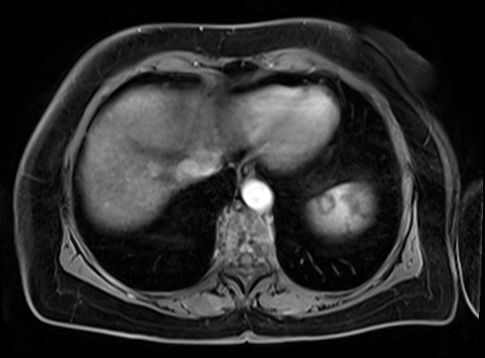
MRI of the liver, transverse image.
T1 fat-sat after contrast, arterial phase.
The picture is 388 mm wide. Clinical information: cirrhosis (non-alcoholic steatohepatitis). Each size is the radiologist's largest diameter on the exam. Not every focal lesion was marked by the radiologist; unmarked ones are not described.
- Findings: This image shows a 13 mm lesion in segment 8. It is hyperenhancing in the arterial phase.
- Impression: Reading of the full exam: LI-RADS LR-3. Recorded as a presumed dysplastic nodule; not diagnosed as HCC.